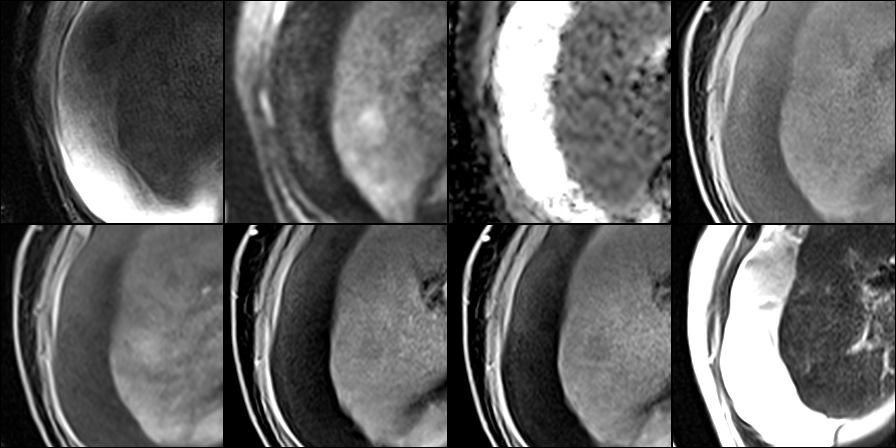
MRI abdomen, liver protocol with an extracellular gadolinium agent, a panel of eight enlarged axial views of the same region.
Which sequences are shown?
Tiles from left to right. Upper row: fat-suppressed T2; high-b DWI; ADC map; pre-contrast T1. Lower row: arterial phase; portal venous phase; delayed phase; T2 HASTE.
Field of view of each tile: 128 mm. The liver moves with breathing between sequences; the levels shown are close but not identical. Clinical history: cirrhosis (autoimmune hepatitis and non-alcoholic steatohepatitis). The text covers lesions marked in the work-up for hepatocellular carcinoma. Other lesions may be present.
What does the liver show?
This image shows an observation of 15 mm in segment VI. It is hyperintense on high b-value diffusion. It is visible on the ADC map. It enhances more than the liver in the arterial phase. It washes out in the portal venous phase and shows no capsule. It washes out in the delayed phase. It cannot be told from the liver on T2 or on pre-contrast T1.
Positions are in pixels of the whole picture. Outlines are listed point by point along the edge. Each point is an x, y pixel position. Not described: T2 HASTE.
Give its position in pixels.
Outline of the observation on the delayed phase tile: 596,336 606,336 611,341 609,355 602,360 585,353 587,343.
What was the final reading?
Observation of 15 mm in segment VI. Major LI-RADS features recorded: arterial phase hyperenhancement and washout. LI-RADS category LR-5 (definitely HCC). HCC by imaging criteria.